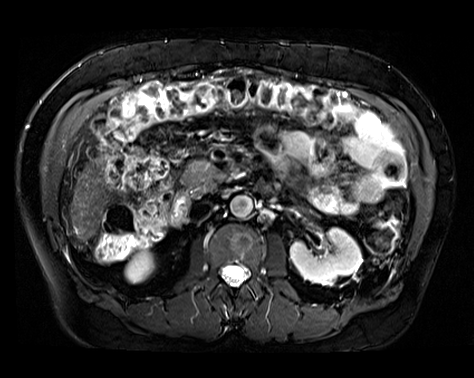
Hepatic MRI, transverse image.
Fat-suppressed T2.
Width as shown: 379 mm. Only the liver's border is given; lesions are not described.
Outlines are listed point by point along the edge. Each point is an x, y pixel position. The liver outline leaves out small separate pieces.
The liver's border passes through 96,175 103,185 103,206 97,215 94,228 90,231 86,231 83,230 76,221 76,206 78,203 81,185 86,180.